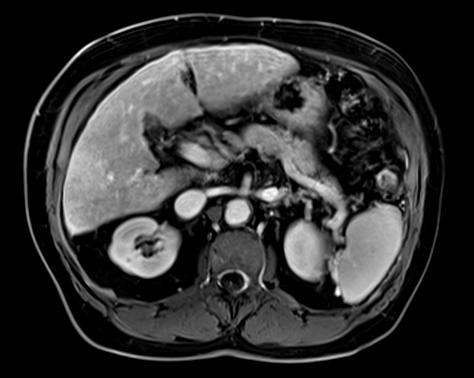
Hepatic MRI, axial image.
Fat-suppressed T1, delayed phase.
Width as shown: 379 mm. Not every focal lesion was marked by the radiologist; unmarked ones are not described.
- Findings: There is a lesion of 63 mm in segments V, VI, VII and VIII. It stays brighter than the liver in the delayed phase (no washout) and shows no capsule. It is cut away from its widest part here.
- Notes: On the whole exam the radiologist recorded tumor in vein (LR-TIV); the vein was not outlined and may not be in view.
- Impression: Biopsy showed hepatocellular carcinoma.